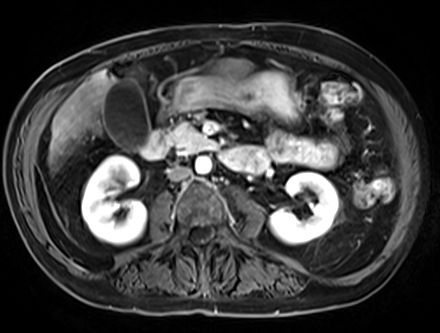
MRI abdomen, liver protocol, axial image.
Fat-suppressed T1, arterial phase.
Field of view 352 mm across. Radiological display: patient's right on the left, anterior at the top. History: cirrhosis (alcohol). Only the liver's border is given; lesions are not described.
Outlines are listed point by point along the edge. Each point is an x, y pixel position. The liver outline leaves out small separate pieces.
The liver's border passes through (102, 73) (110, 84) (102, 99) (96, 116) (79, 133) (72, 136) (58, 156) (54, 160) (50, 161) (51, 149) (55, 137) (54, 123) (58, 111) (78, 88) (91, 78). A separate part of the liver in this plane: (227, 59) (246, 60) (251, 63) (253, 67) (244, 71) (239, 77) (229, 77) (216, 72) (211, 72) (215, 65) (220, 61).